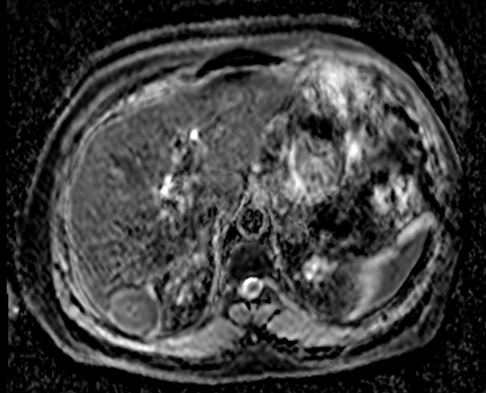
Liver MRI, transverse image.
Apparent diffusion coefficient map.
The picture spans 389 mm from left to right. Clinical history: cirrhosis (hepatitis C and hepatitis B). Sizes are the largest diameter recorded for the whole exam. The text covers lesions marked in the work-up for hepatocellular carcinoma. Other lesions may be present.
Description: A lesion of 5.0 cm in segments VI and VII is seen. It is visible on the ADC map.
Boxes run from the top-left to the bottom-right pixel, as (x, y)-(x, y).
Position of the lesion: (110, 286)-(157, 337).
IMPRESSION: Reading of the full exam: LR-5 (definitely HCC). Diagnosed as hepatocellular carcinoma on imaging.